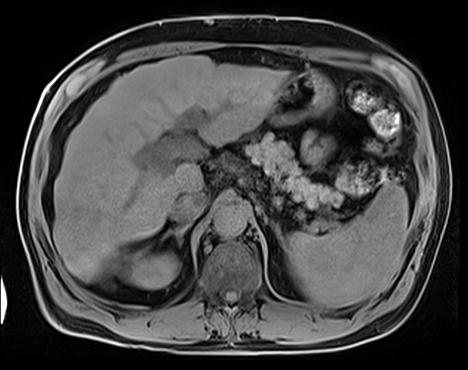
MRI of the liver, axial image.
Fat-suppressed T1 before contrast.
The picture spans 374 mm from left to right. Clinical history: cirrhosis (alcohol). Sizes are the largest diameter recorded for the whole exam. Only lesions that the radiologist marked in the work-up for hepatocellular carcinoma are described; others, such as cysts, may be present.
Description: 1.6 cm segment III lesion. It has nearly the same signal as the liver on pre-contrast T1. This slice passes off its center.
Conclusion: On the whole exam it was read as LR-4 (probably HCC). Tissue diagnosis: moderately differentiated HCC.